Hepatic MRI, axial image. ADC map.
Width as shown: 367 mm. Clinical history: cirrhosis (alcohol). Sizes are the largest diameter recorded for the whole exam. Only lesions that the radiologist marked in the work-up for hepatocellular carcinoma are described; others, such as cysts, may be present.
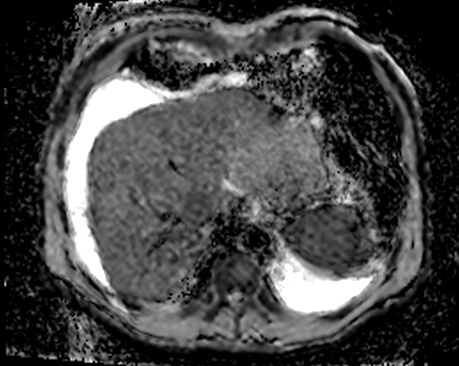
Observation of 28 mm in segment 8. It can be seen on the ADC map.
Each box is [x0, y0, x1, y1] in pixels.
Bounding box of the observation: [185, 193, 209, 222]. Reading of the full exam: LR-5 (definitely HCC). Biopsy: hepatocellular carcinoma.